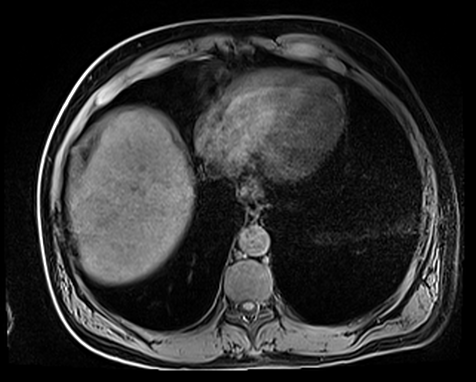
MRI abdomen, liver protocol, axial slice.
Pre-contrast T1 with fat suppression.
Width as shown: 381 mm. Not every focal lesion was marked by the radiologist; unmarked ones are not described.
{"findings": "There is a lesion of 13 mm in segment 7. It is hypointense on pre-contrast T1.",
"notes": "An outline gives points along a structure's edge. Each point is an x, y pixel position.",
"position": "Outline of the lesion: (113, 243) (119, 243) (122, 248) (114, 249) (111, 246).", "impression": "On the whole exam it was read as LI-RADS LR-2. Recorded as a hemangioma."}